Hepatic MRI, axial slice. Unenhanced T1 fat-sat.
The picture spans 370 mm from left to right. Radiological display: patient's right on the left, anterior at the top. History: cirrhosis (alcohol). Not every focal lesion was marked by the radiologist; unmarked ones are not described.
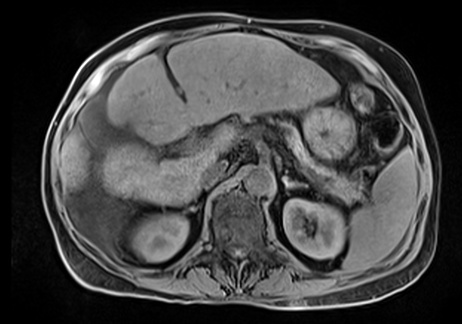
IMPRESSION: This patient had no HCC.